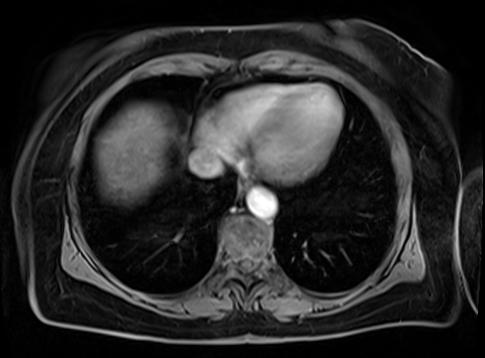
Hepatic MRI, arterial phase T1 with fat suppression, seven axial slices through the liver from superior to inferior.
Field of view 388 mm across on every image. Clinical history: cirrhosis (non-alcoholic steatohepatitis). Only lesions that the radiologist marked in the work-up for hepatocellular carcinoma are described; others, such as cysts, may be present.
Image 1
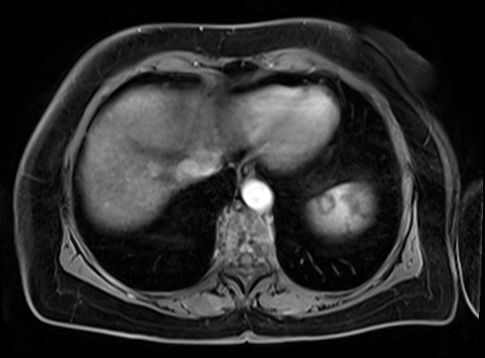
Image 2: A lesion of 13 mm in segment VIII shows arterial phase hyperenhancement.
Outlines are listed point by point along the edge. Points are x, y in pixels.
Outline of the lesion in segment VIII: 149,161 159,165 161,168 159,173 151,175 150,170 147,167.
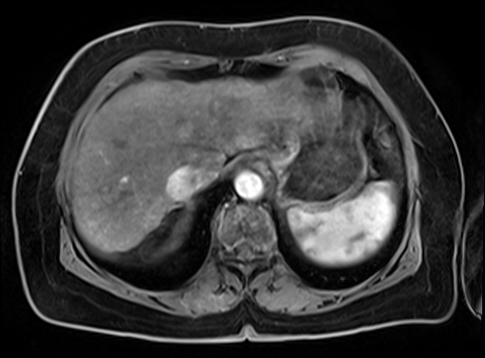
Image 3: A 16 mm segment IV lesion is hyperintense in the arterial phase. The outline of the lesion in segment IV runs through 189,122 191,123 191,131 189,135 187,137 179,136 179,130 185,123.
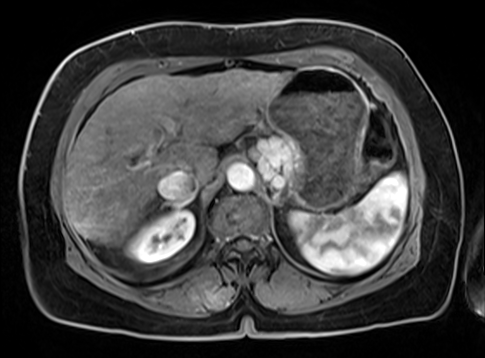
Image 4
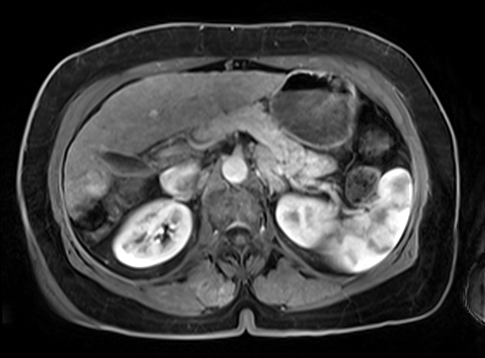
Image 5: A lesion of 30 mm in segment V shows arterial phase hyperenhancement. Outline of the lesion in segment V: 92,170 100,170 104,173 107,180 106,191 99,198 92,197 86,190 90,183 87,175.
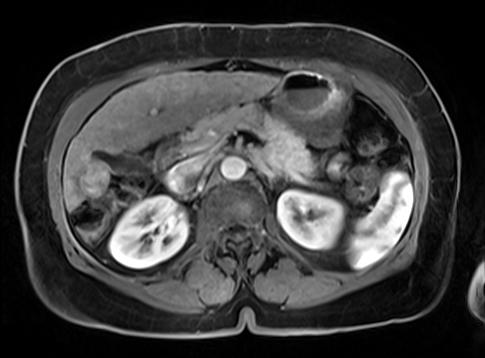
Image 6: The lesion in segment V is seen again. The outline of the lesion in segment V runs through 91,163 99,163 104,165 108,174 108,183 105,190 98,196 88,195 80,184 81,178 86,174 87,167.
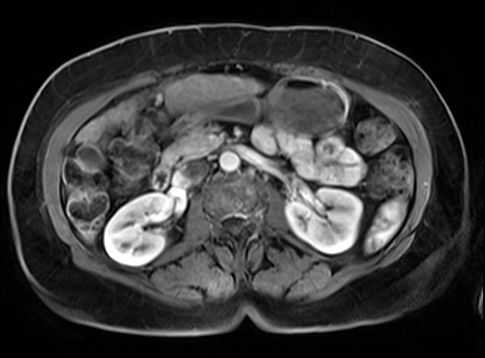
Image 7
IMPRESSION: Three lesions marked on this exam: lesion of 13 mm in segment VIII, LR-3, presumed dysplastic nodule; lesion of 16 mm in segment IV, LR-3, presumed dysplastic nodule; 30 mm lesion in segment V, LR-5, biopsy-proven HCC. Single tumor, early stage by the Barcelona criteria. Background liver as recorded for the exam: moderate cirrhotic distortion, a nodular contour and varices as a sign of portal hypertension.